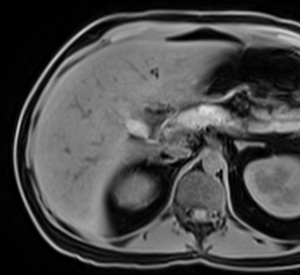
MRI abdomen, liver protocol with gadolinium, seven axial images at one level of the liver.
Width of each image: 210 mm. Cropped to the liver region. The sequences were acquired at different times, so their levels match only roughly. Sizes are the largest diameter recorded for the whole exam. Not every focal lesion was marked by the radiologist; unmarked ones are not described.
1. Pre-contrast T1 with fat suppression.
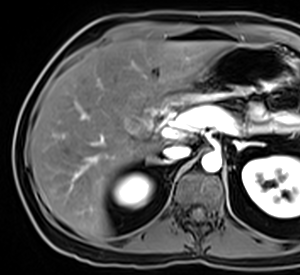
2. T1 fat-sat after contrast, arterial phase.
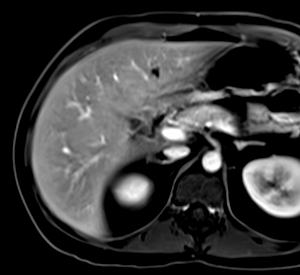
3. T1 fat-sat after contrast, portal venous phase.
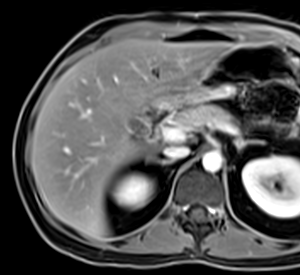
4. Delayed phase T1 with fat suppression.
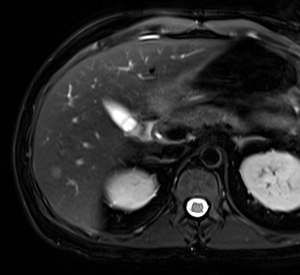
5. T2 fat-sat.
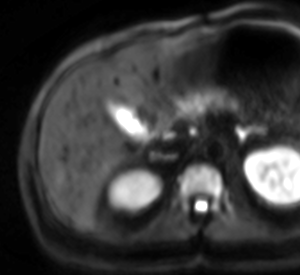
6. Diffusion-weighted, high b-value (b = 600 s/mm²).
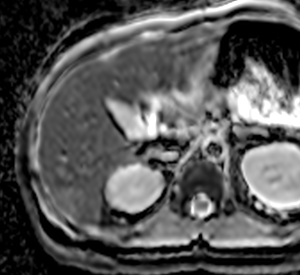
7. ADC map.
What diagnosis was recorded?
No HCC was found on this exam. Chronic liver disease without cirrhosis.